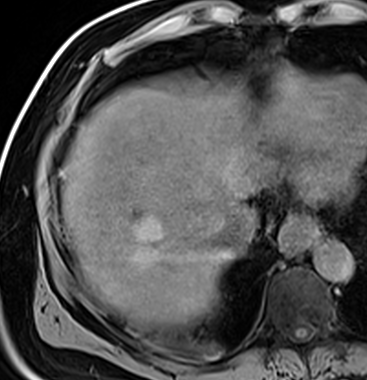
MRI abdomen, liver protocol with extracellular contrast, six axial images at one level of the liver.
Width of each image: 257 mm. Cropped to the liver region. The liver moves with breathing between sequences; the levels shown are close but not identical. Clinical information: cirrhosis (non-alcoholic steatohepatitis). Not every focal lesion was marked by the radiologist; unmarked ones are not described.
1. Pre-contrast T1 with fat suppression. A 26 mm segment 8 observation is brighter than the liver on pre-contrast T1.
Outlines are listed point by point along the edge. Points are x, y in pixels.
The outline of the observation runs through (147, 215) (153, 215) (155, 217) (155, 222) (160, 227) (162, 233) (160, 239) (140, 241) (132, 235) (132, 225) (134, 222) (144, 222).
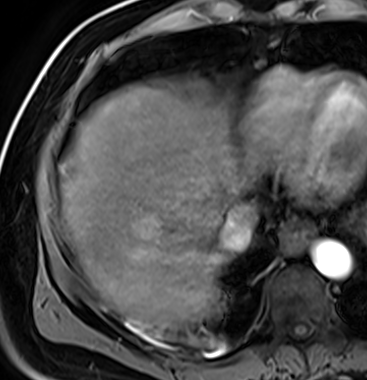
2. First of three arterial acquisitions.
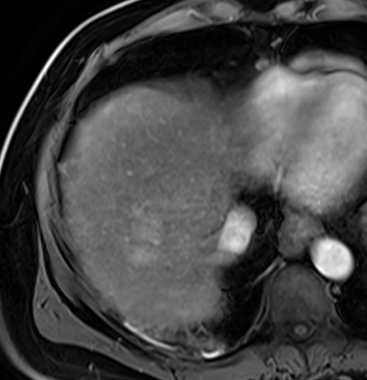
3. Arterial phase, second of three in one breath-hold.
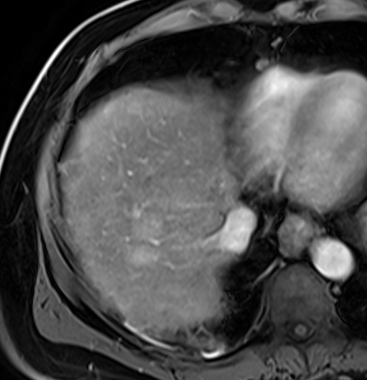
4. Third of three arterial acquisitions. The observation is hyperintense in the arterial phase. Outline of the observation: (146, 213) (151, 213) (160, 218) (161, 234) (152, 239) (147, 237) (132, 238) (133, 222) (141, 219).
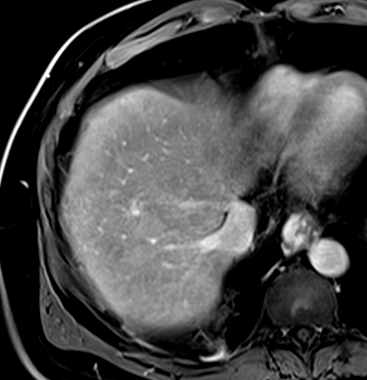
5. Fat-suppressed T1, portal venous phase. The observation shows no washout in the portal venous phase and shows no capsule. Outline of the observation: (144, 211) (163, 222) (163, 230) (154, 237) (148, 235) (135, 235) (133, 231) (133, 228) (142, 221) (142, 214).
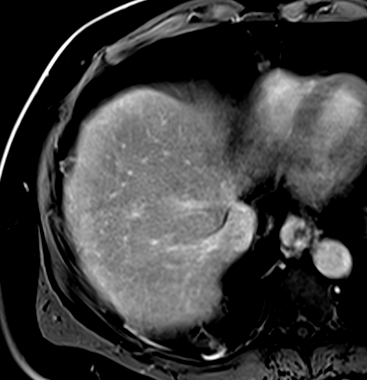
6. T1 fat-sat after contrast, delayed phase. The observation has no correlate in the delayed phase.
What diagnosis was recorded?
Observation of 26 mm in segment 8. LR-3, intermediate probability of malignancy. The major features alone would give LR-4; the radiologist chose one step lower. Recorded as a presumed dysplastic nodule; not diagnosed as HCC.